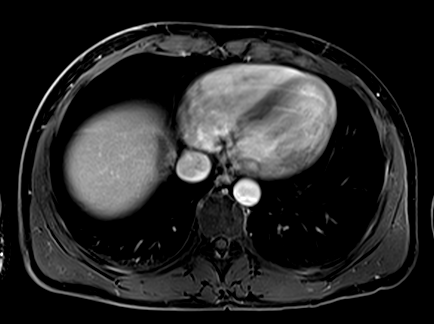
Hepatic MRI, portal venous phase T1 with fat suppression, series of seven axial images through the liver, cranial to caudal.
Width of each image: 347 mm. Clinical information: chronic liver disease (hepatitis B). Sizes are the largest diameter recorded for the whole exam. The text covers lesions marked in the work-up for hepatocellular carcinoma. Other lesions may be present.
(1/7)
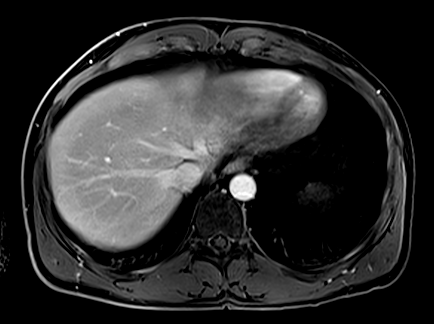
(2/7)
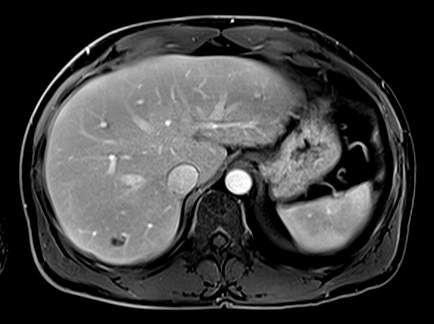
(3/7)
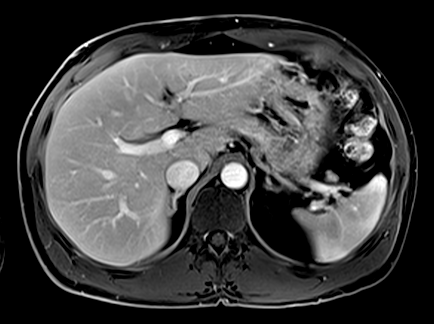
(4/7)
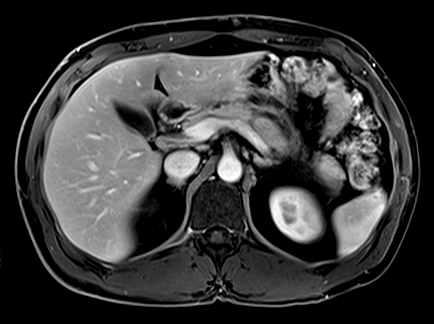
(5/7)
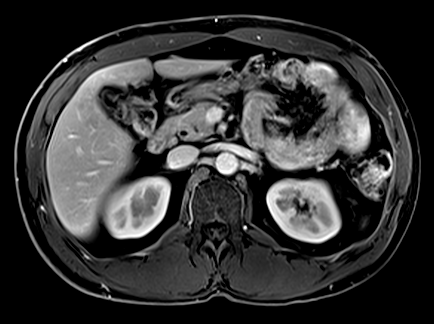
(6/7)
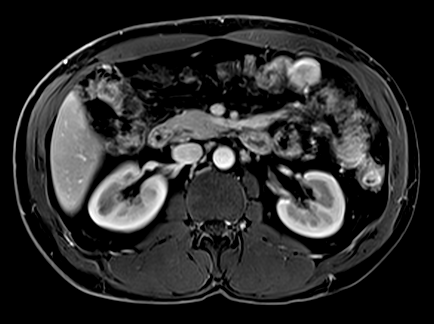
(7/7)
IMPRESSION: This patient had no HCC.